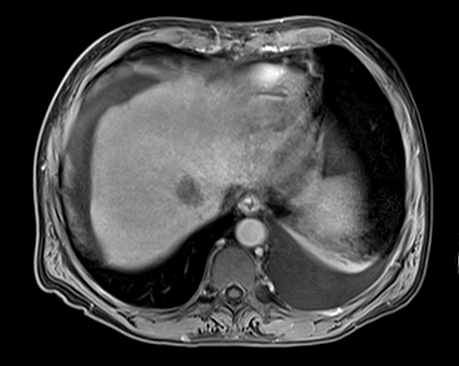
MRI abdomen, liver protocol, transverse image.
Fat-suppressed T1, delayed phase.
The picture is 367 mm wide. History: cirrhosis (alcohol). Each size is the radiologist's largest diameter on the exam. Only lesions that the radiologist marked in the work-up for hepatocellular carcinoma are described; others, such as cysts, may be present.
FINDINGS: A 28 mm segment VIII lesion is seen. It is darker than the liver in the delayed phase. An enhancing capsule in the delayed phase was recorded for this lesion.